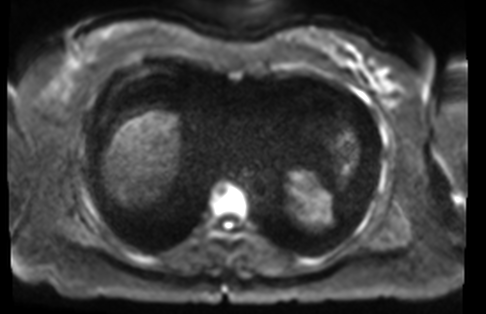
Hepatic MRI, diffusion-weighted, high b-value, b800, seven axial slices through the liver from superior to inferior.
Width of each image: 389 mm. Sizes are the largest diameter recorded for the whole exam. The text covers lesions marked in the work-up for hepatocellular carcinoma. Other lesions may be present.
Image 1 of 7
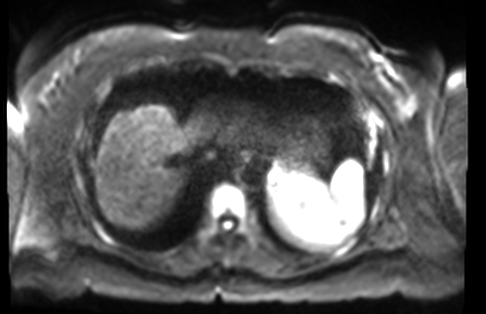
Image 2 of 7
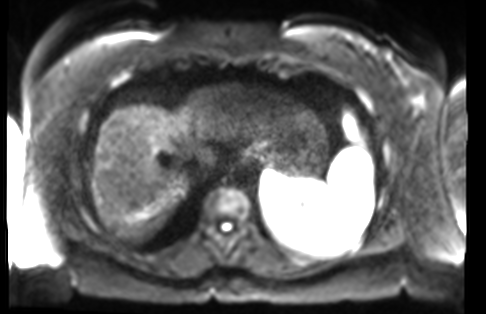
Image 3 of 7
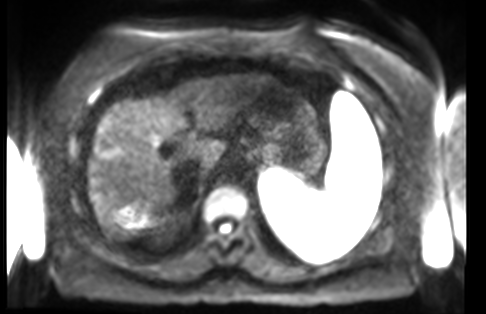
Image 4 of 7
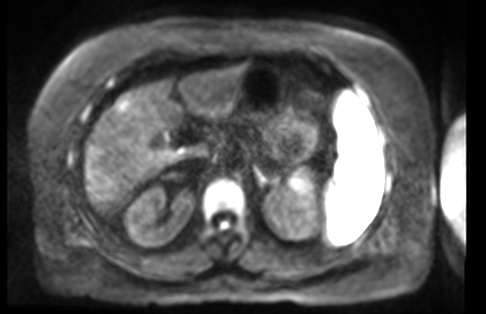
Image 5 of 7: A 13 mm observation in segment V has high signal on high b-value diffusion.
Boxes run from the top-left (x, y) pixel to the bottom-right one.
Bounding box of the observation in segment V: (117, 100) to (128, 110).
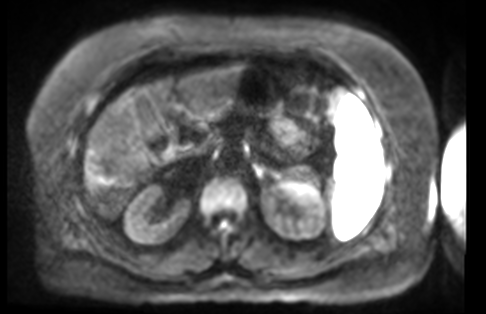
Image 6 of 7
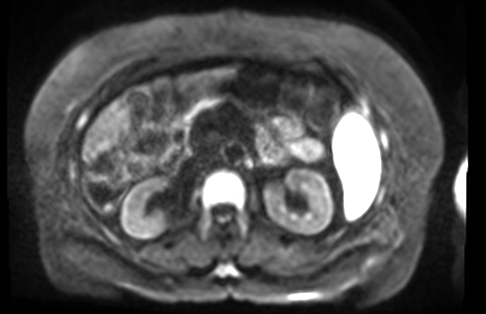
Image 7 of 7
The observation of 11 mm in segment VIII is not visible on high b-value diffusion. Two lesions marked on this exam: observation of 13 mm in segment V, LR-4, biopsy-proven HCC; 11 mm segment VIII observation, LR-3, presumed dysplastic nodule. Recorded pattern: single tumor; Barcelona criteria: very early stage. Background: cirrhosis. The radiologist recorded extensive cirrhotic distortion and a nodular contour.